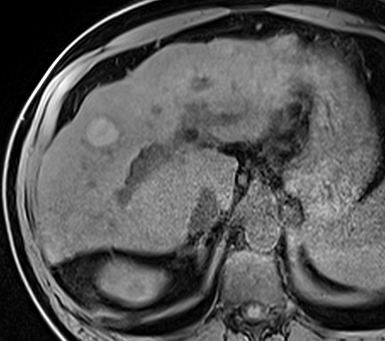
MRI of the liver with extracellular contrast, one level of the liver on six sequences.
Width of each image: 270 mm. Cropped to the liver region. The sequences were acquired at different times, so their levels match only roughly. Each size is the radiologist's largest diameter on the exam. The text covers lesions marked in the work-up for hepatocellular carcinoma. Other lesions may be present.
Image 1 of 6: Fat-suppressed T1 before contrast. A lesion of 2.8 cm in segment VIII has high signal on pre-contrast T1.
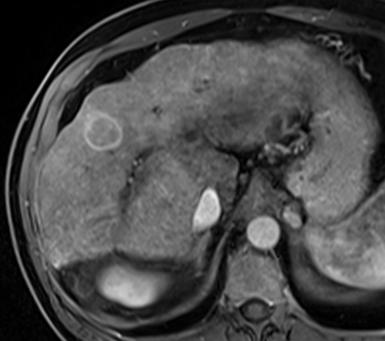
Image 2 of 6: T1 fat-sat after contrast, arterial phase. The lesion is hyperintense in the arterial phase.
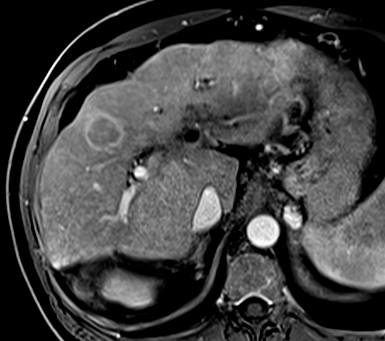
Image 3 of 6: Portal venous phase T1 with fat suppression. The lesion is about isointense to the liver in the portal venous phase and has an enhancing capsule.
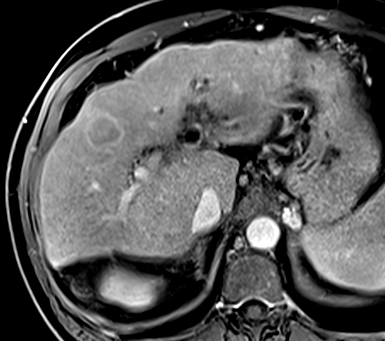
Image 4 of 6: T1 fat-sat after contrast, delayed phase. The lesion has nearly the same signal as the liver in the delayed phase and has an enhancing capsule.
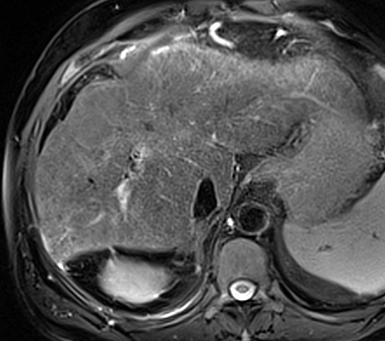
Image 5 of 6: Fat-suppressed T2. The lesion is about isointense to the liver on T2.
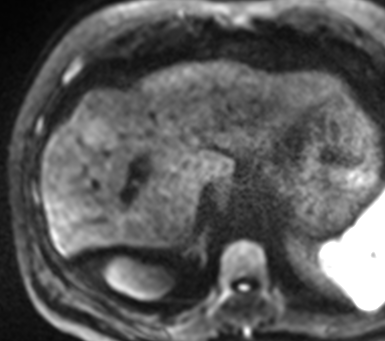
Image 6 of 6: Diffusion-weighted, high b-value (b = 800 s/mm²). The lesion has high signal on high b-value diffusion.
IMPRESSION: Lesion of 2.8 cm in segment VIII. Major features: arterial phase hyperenhancement and an enhancing capsule. LR-5 (definitely HCC). HCC by imaging criteria.